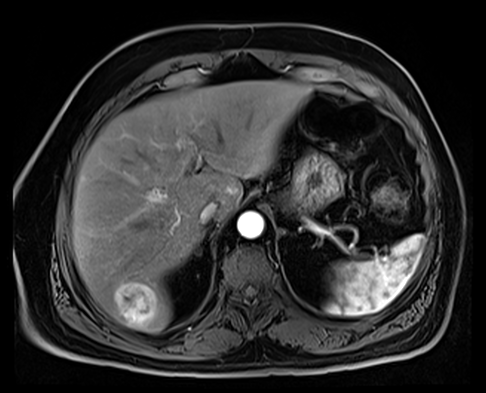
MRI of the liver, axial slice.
T1 fat-sat after contrast, arterial phase.
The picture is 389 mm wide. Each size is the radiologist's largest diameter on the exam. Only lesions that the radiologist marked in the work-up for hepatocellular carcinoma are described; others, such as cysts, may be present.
- Findings: There is a 50 mm observation in segments 6 and 7. It shows arterial phase hyperenhancement. There is an observation of 14 mm in segment 1. It is hyperenhancing in the arterial phase.